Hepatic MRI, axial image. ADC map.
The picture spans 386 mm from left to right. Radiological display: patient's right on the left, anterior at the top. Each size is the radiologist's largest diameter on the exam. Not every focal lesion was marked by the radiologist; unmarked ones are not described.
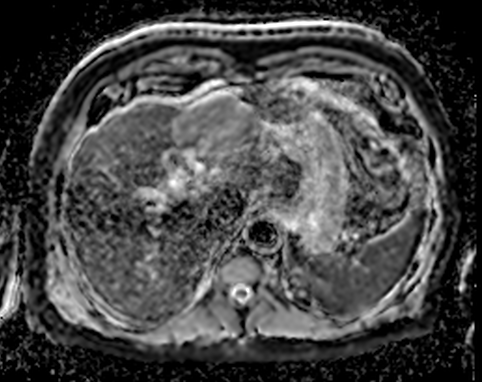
Findings: This image shows a 62 mm mass in segments 2 and 3. It can be seen on the ADC map.
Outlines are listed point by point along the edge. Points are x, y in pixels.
The outline of the mass runs through 215,99 231,99 250,112 253,115 253,124 248,132 238,142 225,150 208,150 180,139 176,131 176,120 178,117 197,106.